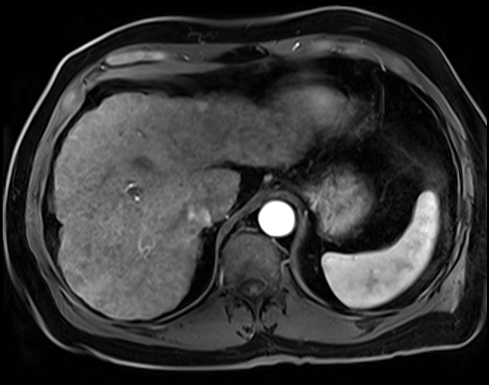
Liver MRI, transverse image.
Fat-suppressed T1, arterial phase.
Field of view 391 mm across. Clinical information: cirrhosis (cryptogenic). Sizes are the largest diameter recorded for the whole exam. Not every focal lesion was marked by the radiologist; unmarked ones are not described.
- Findings: This image shows a 31 mm observation in segment IV. It is hyperintense in the arterial phase. It is cut away from its widest part here. A 10 mm segment II observation is seen. It is hyperenhancing in the arterial phase.
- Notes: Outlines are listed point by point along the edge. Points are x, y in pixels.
- Position: The outline of the observation in segment IV runs through 163,142 167,142 176,152 176,161 167,170 159,169 154,164 150,156 151,149. The outline of the observation in segment II runs through 197,102 206,103 206,108 204,111 200,111 198,109.
- Impression: Whole exam. The observation in segment IV: LR-5, HCC by imaging. The observation in segment II: LR-3, presumed dysplastic nodule.